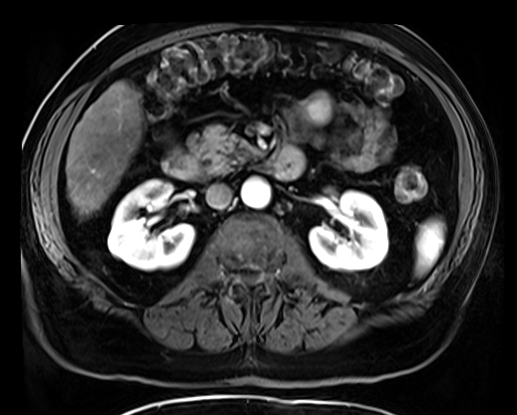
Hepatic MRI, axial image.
Fat-suppressed T1, arterial phase.
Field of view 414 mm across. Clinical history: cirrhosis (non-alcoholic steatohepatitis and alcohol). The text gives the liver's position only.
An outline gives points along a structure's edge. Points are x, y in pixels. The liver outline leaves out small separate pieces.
Liver outline: 120,82 124,82 133,93 138,94 141,133 136,146 128,156 118,182 108,194 101,207 88,216 83,216 80,215 76,209 76,204 69,193 69,160 76,129 109,91.